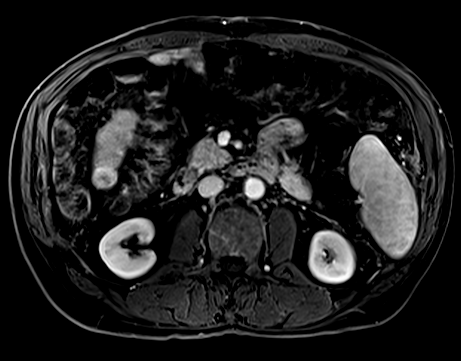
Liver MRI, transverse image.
Fat-suppressed T1, portal venous phase.
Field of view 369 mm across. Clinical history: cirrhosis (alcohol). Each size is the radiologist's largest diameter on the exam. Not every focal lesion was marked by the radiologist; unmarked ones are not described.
Description: There is a 23 mm observation in segment 6. It is about isointense to the liver in the portal venous phase and is bordered by an enhancing capsule. Washout in the portal venous phase was recorded for this lesion and is subtle at most on this image.
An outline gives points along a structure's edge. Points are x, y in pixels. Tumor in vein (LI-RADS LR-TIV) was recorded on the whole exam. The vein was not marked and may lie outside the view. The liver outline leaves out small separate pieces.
IMPRESSION: Recorded diagnosis: HCC.
The liver's border passes through 127,110 134,114 135,125 132,139 125,144 122,154 114,166 116,170 116,179 110,185 98,187 93,178 93,169 95,167 96,153 98,151 98,137 114,112.